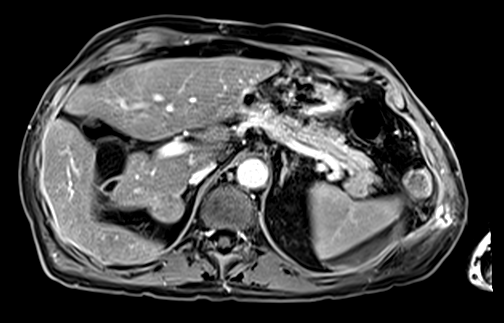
MRI abdomen, liver protocol, axial slice.
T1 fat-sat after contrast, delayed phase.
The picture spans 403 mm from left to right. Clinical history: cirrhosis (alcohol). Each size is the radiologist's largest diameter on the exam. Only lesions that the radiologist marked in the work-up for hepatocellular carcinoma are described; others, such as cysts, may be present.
A 35 mm segment VII observation is seen. It has nearly the same signal as the liver in the delayed phase and has an enhancing capsule. This slice passes off its center. Washout in the delayed phase was recorded for this lesion and is subtle at most on this image.
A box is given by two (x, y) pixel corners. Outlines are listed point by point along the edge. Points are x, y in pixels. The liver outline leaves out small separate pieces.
Bounding box of the observation: (154, 196)-(181, 221). With all sequences, the radiologist's category is LI-RADS category LR-5 (definitely HCC). Biopsy: well differentiated hepatocellular carcinoma.
The liver's border passes through (161, 58) (260, 58) (262, 60) (270, 60) (273, 63) (279, 63) (280, 66) (267, 75) (263, 75) (256, 81) (240, 97) (235, 108) (227, 113) (222, 119) (221, 125) (217, 131) (217, 136) (213, 140) (214, 160) (206, 169) (195, 174) (187, 188) (181, 194) (184, 201) (184, 215) (179, 223) (179, 227) (171, 233) (162, 236) (165, 245) (163, 254) (154, 261) (131, 263) (93, 261) (65, 240) (55, 227) (52, 217) (45, 207) (41, 195) (39, 177) (37, 175) (39, 172) (39, 139) (42, 128) (47, 118) (54, 111) (58, 110) (61, 102) (71, 90) (100, 71) (110, 68) (121, 68) (123, 66) (143, 65).